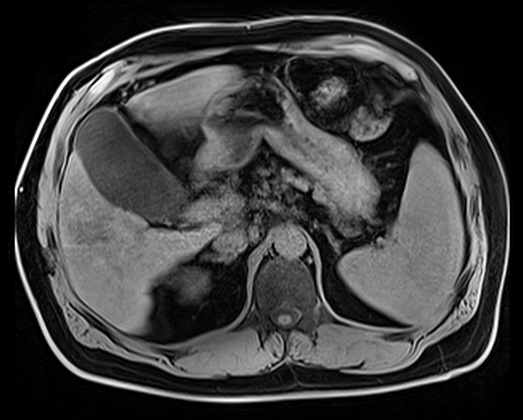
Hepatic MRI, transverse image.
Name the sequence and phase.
Unenhanced T1 fat-sat.
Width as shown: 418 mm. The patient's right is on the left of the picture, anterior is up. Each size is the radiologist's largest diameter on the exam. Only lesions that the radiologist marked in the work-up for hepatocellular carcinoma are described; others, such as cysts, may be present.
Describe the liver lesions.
There is a 21 mm lesion in segment 6. It has nearly the same signal as the liver on pre-contrast T1. This slice passes off its center.
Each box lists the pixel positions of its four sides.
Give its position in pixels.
The lesion lies within left=93, top=255, right=107, bottom=273.